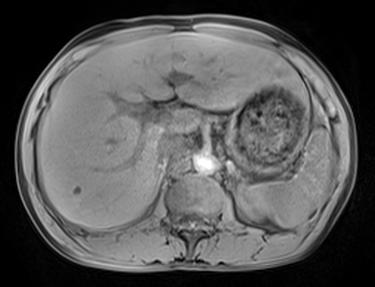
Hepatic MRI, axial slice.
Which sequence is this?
Fat-suppressed T1 before contrast.
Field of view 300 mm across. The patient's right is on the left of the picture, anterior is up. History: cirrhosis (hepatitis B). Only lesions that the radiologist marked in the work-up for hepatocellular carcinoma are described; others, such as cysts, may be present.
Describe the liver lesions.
12 mm segment 2 lesion. It has low signal on pre-contrast T1.